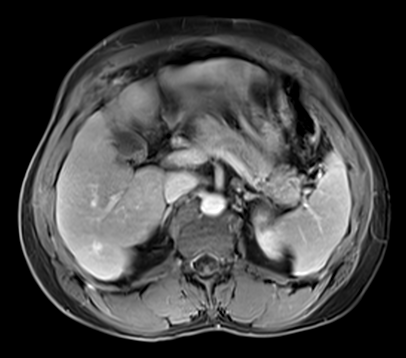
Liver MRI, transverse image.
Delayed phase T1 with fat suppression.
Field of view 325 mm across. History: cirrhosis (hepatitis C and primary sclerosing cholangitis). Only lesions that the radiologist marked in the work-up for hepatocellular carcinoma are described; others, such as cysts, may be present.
Impression: No hepatocellular carcinoma was diagnosed in this patient.